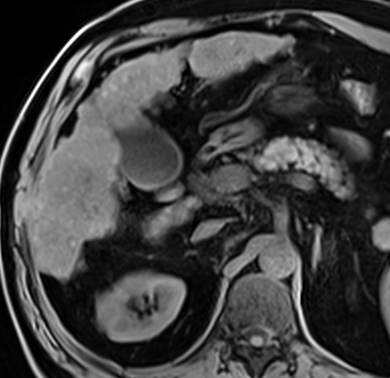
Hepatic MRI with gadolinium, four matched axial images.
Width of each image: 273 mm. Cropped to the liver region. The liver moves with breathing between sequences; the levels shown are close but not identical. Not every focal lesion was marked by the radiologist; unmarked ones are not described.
1. Fat-suppressed T1 before contrast. The mass of 4.8 cm in segment 5 cannot be told from the liver on pre-contrast T1.
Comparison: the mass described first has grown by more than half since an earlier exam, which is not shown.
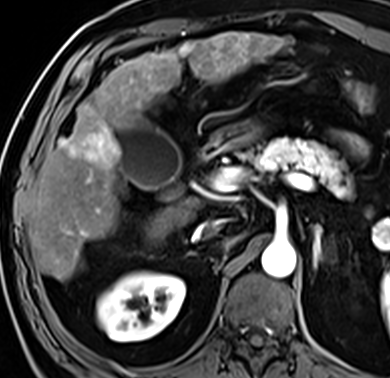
2. Arterial phase T1 with fat suppression. The mass is hyperenhancing in the arterial phase.
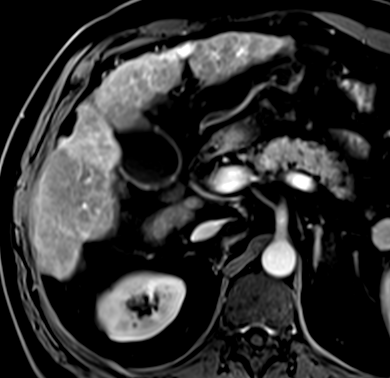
3. Fat-suppressed T1, portal venous phase. The mass is brighter than the liver in the portal venous phase.
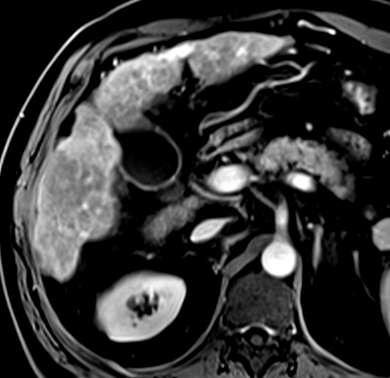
4. Delayed phase T1 with fat suppression. The mass is brighter than the liver in the delayed phase.
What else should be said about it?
The radiologist also recorded an enhancing capsule. Washout was recorded for this lesion but is not obvious on these images.
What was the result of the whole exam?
4.8 cm segment 5 mass. LR-5, definitely HCC. Biopsy: well differentiated hepatocellular carcinoma.